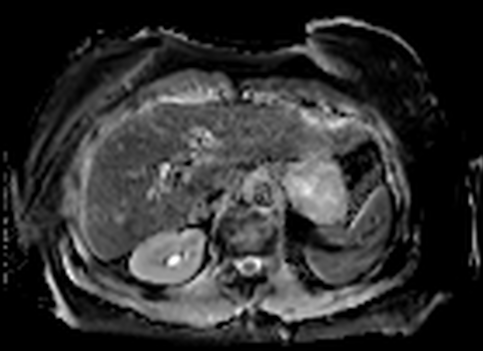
Liver MRI, axial slice.
Apparent diffusion coefficient map.
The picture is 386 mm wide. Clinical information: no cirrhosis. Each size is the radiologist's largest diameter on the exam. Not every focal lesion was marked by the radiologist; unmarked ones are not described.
- Impression: No HCC was found on this exam.